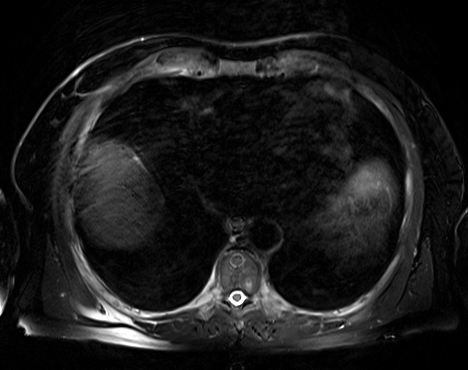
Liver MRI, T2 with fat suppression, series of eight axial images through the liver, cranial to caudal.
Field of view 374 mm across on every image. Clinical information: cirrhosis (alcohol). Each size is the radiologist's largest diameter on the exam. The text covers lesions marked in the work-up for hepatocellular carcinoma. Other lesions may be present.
1.
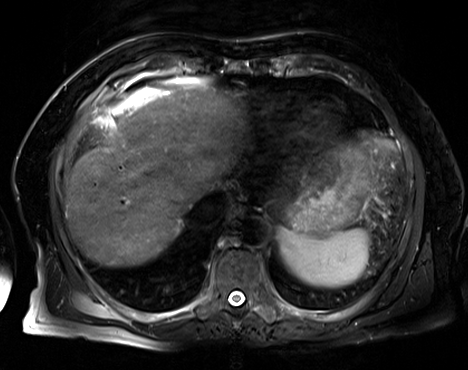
2.
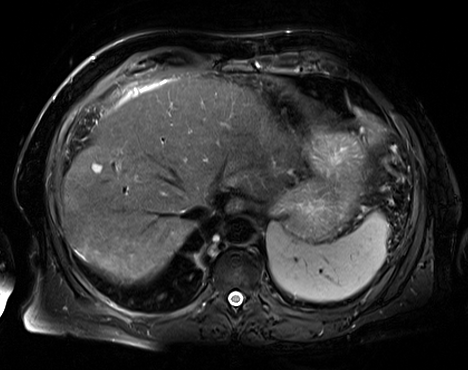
3. A 1.2 cm observation in segment 8 is brighter than the liver on T2.
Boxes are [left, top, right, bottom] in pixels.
Position of the observation in segment 8: [91, 162, 101, 173].
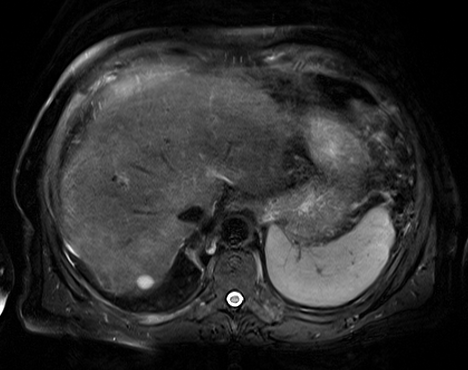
4. An observation of 1.5 cm in segment 7 is markedly hyperintense on T2. Bounding box of the observation in segment 7: [137, 274, 154, 288].
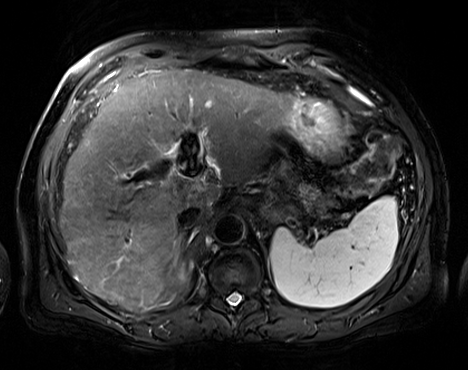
5.
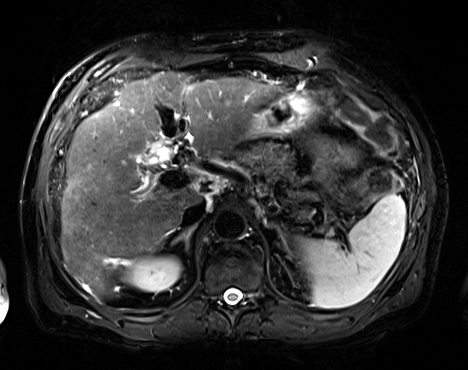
6. A 1.6 cm observation in segment 3 is mildly hyperintense on T2. Position of the observation in segment 3: [191, 110, 210, 131].
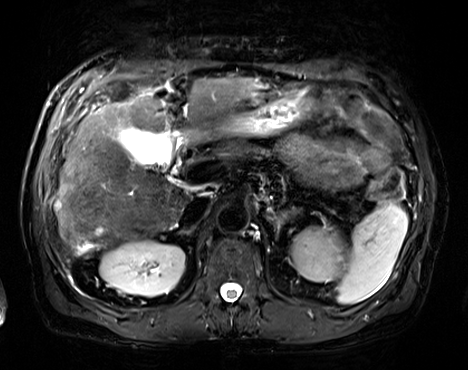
7. A 1.0 cm observation in segment 6 has high signal on T2. Position of the observation in segment 6: [95, 225, 102, 237].
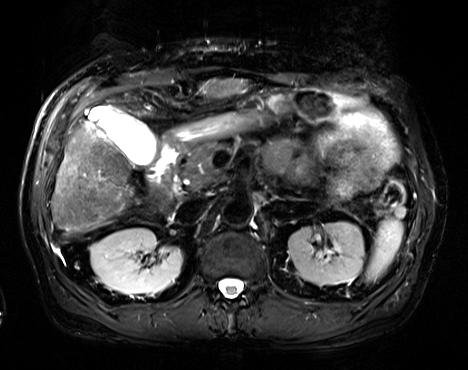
8.
Marked on the whole exam (four): observation of 1.0 cm in segment 6, LR-2, hemangioma; 1.2 cm observation in segment 8, LR-2, hemangioma; observation of 1.6 cm in segment 3, LR-4, biopsy-proven HCC; 1.5 cm observation in segment 7, LR-2, hemangioma. Recorded pattern: single tumor; Barcelona criteria: very early stage. The radiologist recorded moderate cirrhotic distortion.